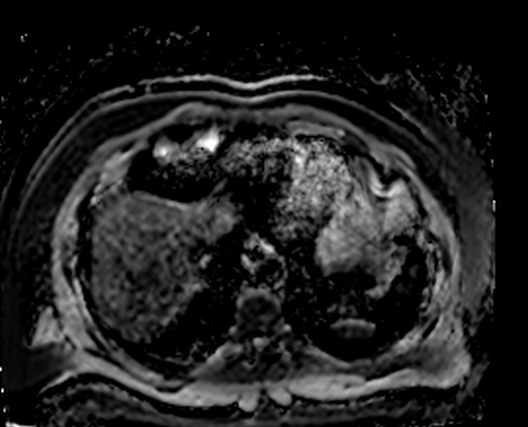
MRI abdomen, liver protocol, apparent diffusion coefficient map, seven axial slices through the liver from superior to inferior.
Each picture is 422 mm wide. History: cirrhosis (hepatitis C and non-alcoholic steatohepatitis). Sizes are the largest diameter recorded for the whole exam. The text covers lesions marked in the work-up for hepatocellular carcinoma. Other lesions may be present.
Image 1 of 7
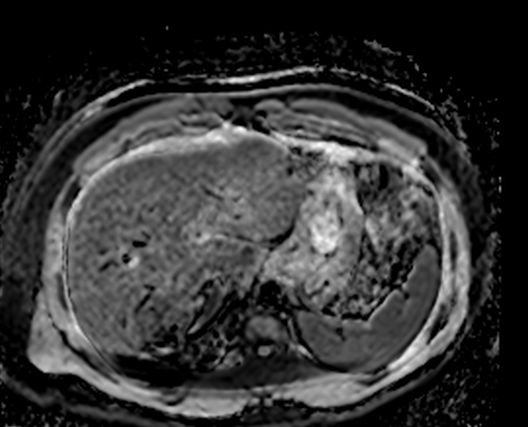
Image 2 of 7
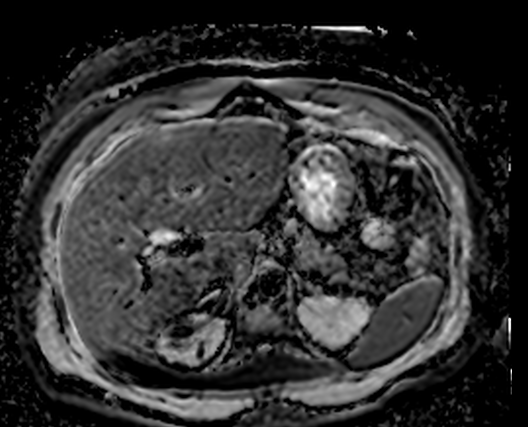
Image 3 of 7
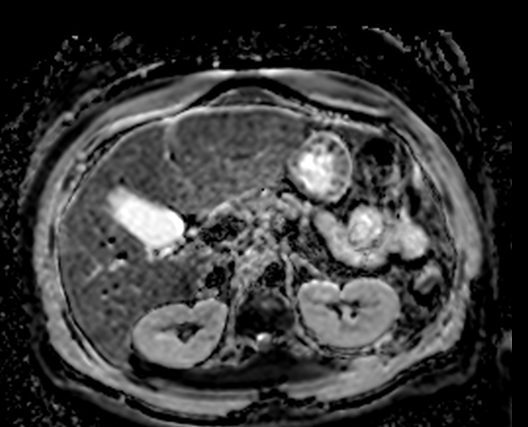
Image 4 of 7
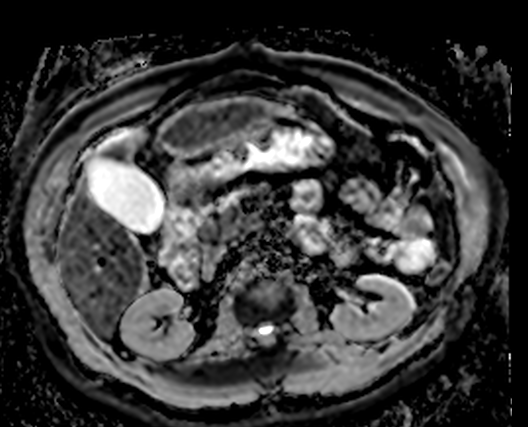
Image 5 of 7
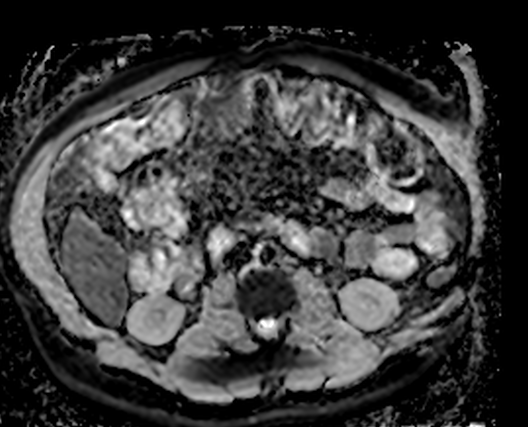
Image 6 of 7
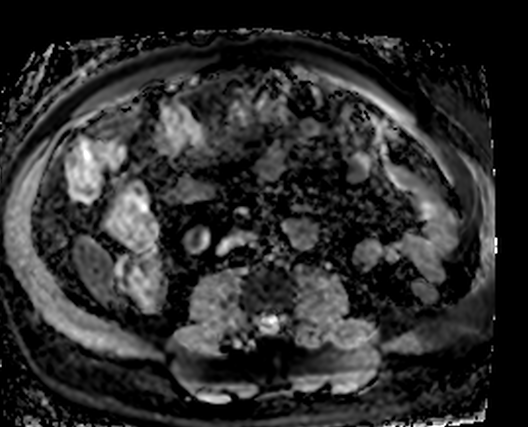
Image 7 of 7
This patient had no HCC.